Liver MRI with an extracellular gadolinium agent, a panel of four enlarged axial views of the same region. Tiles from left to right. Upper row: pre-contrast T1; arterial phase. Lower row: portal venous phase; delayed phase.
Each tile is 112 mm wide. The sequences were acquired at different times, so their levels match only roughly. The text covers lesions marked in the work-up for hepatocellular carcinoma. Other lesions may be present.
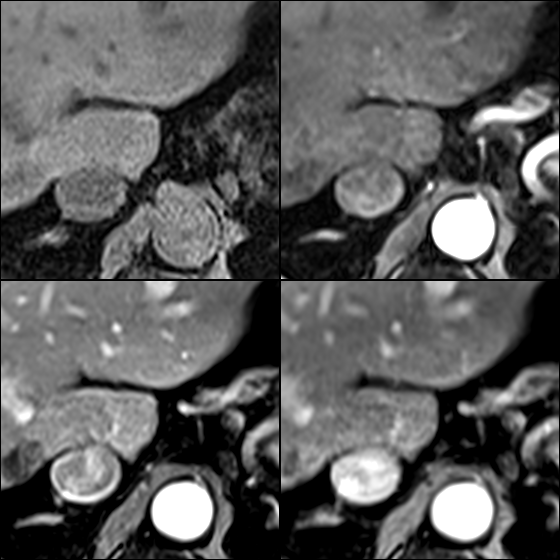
Conclusion: No HCC was found on this exam. Known cirrhosis.